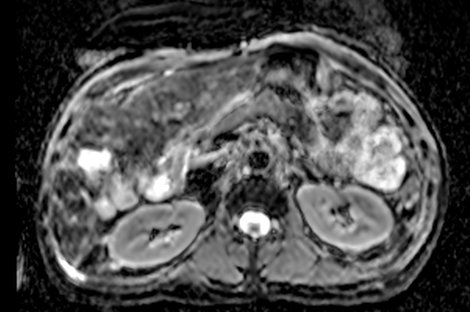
Hepatic MRI, axial image.
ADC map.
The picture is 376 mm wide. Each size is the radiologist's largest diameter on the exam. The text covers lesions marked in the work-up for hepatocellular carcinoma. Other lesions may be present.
IMPRESSION: No hepatocellular carcinoma was diagnosed in this patient. The liver is cirrhotic.